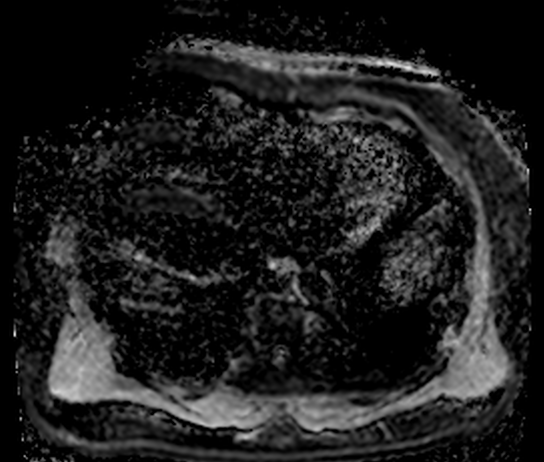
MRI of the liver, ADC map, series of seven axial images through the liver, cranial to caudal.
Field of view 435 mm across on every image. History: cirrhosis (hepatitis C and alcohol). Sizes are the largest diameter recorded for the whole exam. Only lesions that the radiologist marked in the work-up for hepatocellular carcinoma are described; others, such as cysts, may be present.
Image 1 of 7
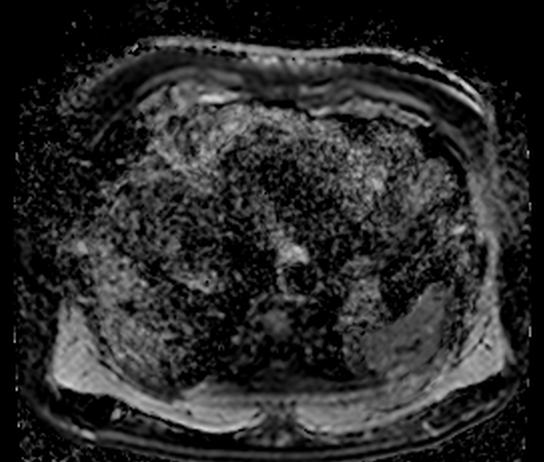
Image 2 of 7
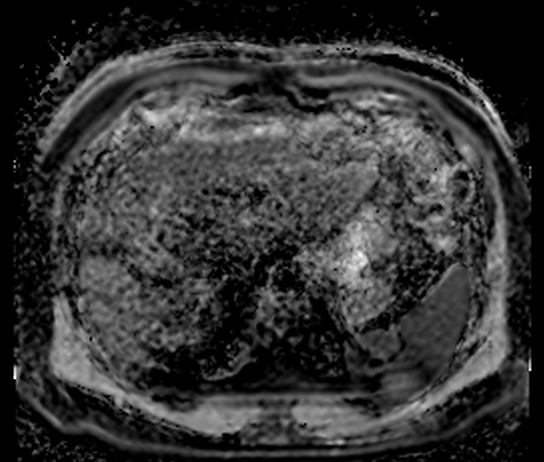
Image 3 of 7
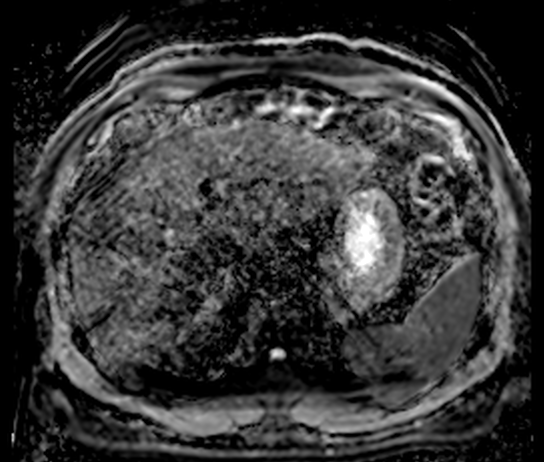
Image 4 of 7
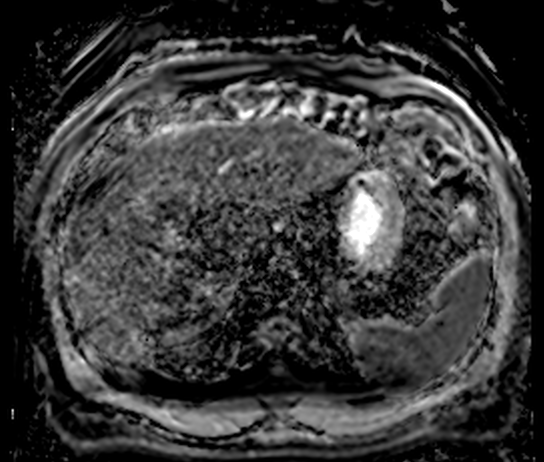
Image 5 of 7
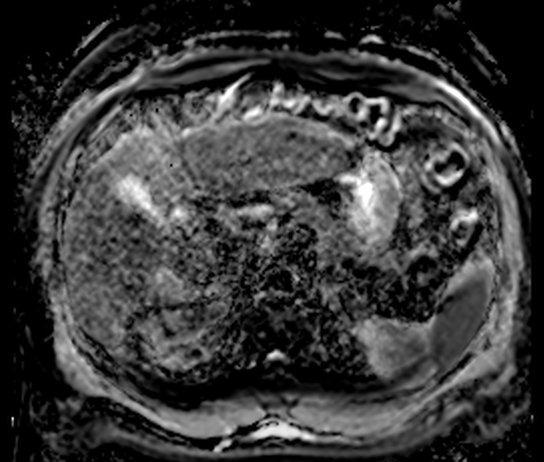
Image 6 of 7: A 3.2 cm segment 6 mass is visible on the ADC map.
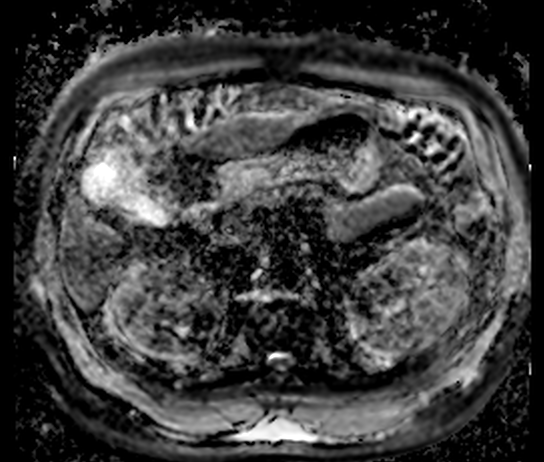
Image 7 of 7
{"impression": "Marked on the whole exam (one): 3.2 cm mass in segment 6, LR-5, HCC by imaging. Single tumor, early stage by the Barcelona criteria. The radiologist recorded moderate cirrhotic distortion."}